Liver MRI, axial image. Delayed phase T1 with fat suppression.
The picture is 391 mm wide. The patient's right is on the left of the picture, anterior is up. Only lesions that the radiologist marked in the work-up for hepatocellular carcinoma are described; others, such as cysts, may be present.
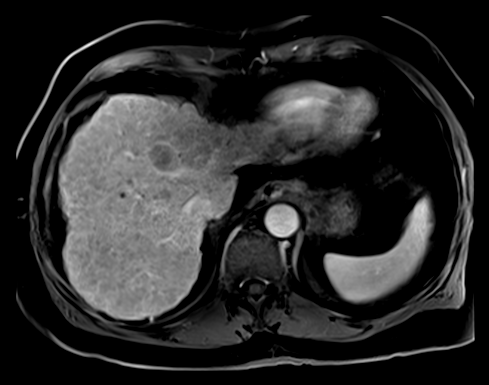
{"findings": "A mass of 31 mm in segment 4 is seen. It is darker than the liver in the delayed phase (washout) and has an enhancing capsule.",
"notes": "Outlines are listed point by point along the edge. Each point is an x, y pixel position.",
"position": "The outline of the mass runs through 159,142 165,142 171,145 178,152 181,160 181,166 180,170 176,174 162,174 151,165 148,157 148,150."}